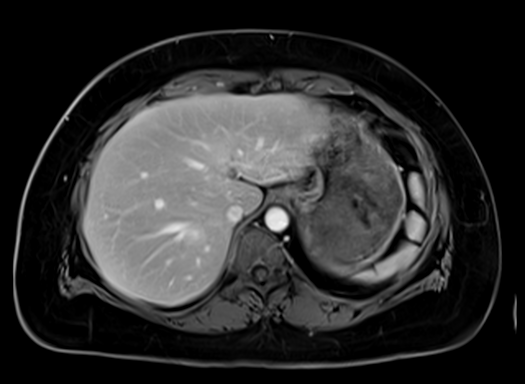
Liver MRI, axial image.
Delayed phase T1 with fat suppression.
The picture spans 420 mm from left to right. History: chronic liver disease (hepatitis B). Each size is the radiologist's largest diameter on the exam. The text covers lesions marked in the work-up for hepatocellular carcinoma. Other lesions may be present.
FINDINGS: Observation of 21 mm in segment 7. It is brighter than the liver in the delayed phase and has no enhancing capsule. Washout in the delayed phase was recorded for this lesion but is not obvious on this image.
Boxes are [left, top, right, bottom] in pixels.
The observation lies within [185, 225, 204, 245].
Impression: Reading of the full exam: LI-RADS LR-5. Tissue diagnosis: well differentiated HCC.